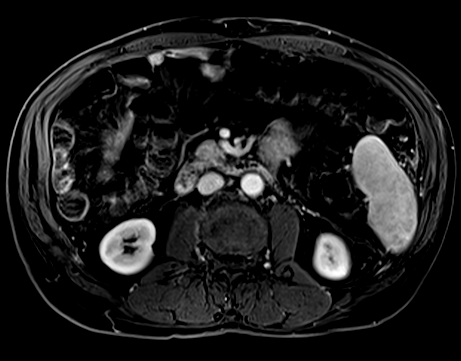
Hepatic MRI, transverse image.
Fat-suppressed T1, portal venous phase.
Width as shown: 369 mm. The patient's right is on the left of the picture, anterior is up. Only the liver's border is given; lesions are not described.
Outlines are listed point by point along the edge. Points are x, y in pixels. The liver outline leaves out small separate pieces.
The liver's border passes through 129,115 129,125 126,134 120,141 113,156 107,156 114,145 115,136 123,129 124,123 129,118.